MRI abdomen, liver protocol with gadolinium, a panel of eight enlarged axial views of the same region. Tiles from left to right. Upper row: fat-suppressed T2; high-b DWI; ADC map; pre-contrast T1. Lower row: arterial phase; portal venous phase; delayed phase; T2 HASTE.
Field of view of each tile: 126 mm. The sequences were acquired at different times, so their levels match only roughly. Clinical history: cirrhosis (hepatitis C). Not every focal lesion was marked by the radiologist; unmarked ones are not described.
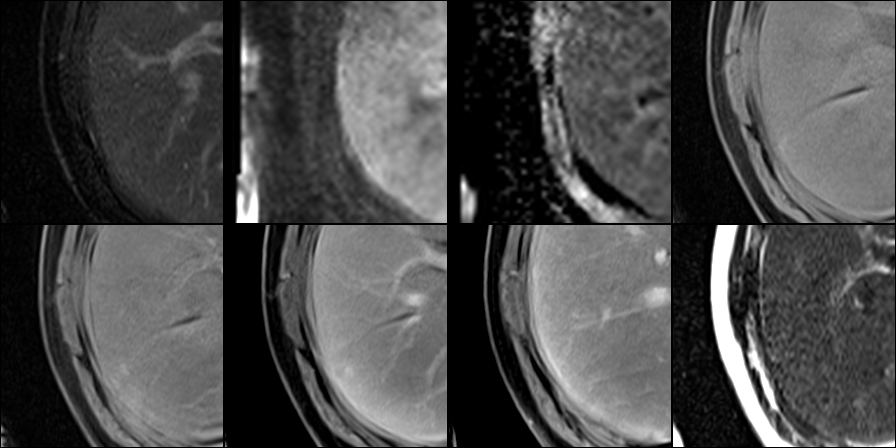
This image shows a 19 mm segment 7 lesion. It is about isointense to the liver on pre-contrast T1. It is brighter than the liver in the arterial phase. It is about isointense to the liver in the portal venous phase and is bordered by an enhancing capsule. It is about isointense to the liver in the delayed phase. It is not visible on T2 or on the ADC map. Washout in the portal venous phase was recorded for this lesion and is subtle at most on these views.
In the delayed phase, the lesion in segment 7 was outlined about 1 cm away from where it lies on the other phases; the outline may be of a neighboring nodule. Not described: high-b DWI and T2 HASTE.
LI-RADS LR-5. Tissue diagnosis: well differentiated HCC.